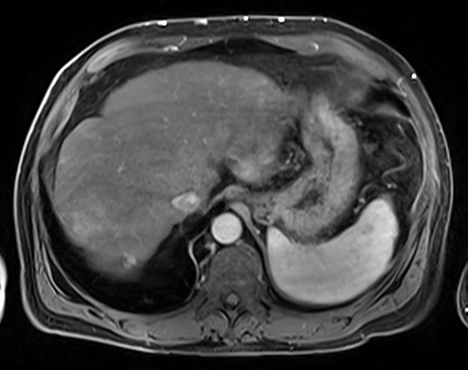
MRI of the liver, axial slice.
Arterial phase T1 with fat suppression.
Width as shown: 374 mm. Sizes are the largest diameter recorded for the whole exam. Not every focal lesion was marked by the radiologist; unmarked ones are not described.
Reading: A 12 mm observation in segment 8 is seen. It is about isointense to the liver in the arterial phase. 15 mm observation in segment 7. It is brighter than the liver in the arterial phase.
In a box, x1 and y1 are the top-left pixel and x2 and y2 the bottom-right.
The observation in segment 8 lies within x1=93 y1=133 x2=100 y2=144. The observation in segment 7 lies within x1=122 y1=255 x2=135 y2=269.
Conclusion: Whole exam. The observation in segment 8: LR-2, hemangioma. The observation in segment 7: LR-2, hemangioma.